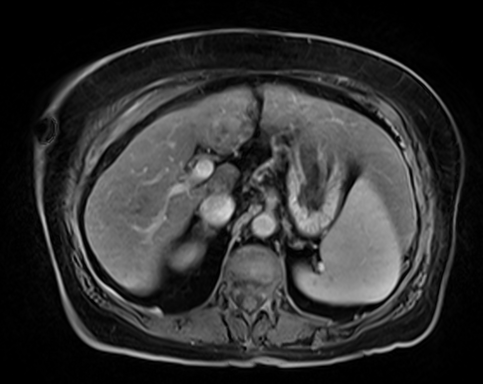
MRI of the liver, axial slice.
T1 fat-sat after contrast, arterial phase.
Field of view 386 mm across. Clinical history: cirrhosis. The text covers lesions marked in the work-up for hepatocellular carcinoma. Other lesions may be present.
There is a mass of 44 mm in segment 4. It shows faint arterial phase hyperenhancement.
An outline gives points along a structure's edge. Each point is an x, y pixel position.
The outline of the mass runs through 230,112 240,113 252,123 251,136 244,140 235,150 231,152 222,153 215,151 209,146 206,139 209,123 215,115. Reading of the full exam: LI-RADS LR-5. Diagnosed as hepatocellular carcinoma on imaging.